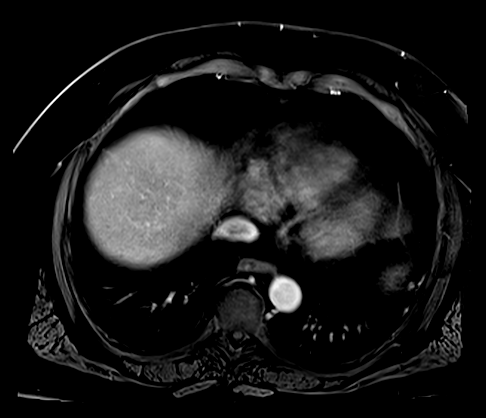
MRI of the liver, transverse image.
T1 fat-sat after contrast, portal venous phase.
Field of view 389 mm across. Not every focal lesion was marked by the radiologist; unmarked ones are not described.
- Impression: No hepatocellular carcinoma was diagnosed in this patient. Chronic liver disease without cirrhosis.
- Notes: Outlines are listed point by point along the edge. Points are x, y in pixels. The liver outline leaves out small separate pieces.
Liver outline: 153,126 173,127 181,130 201,144 219,145 227,151 232,165 232,206 222,211 208,230 196,242 175,257 158,264 133,267 113,260 93,239 84,214 83,197 86,185 98,160 116,145.